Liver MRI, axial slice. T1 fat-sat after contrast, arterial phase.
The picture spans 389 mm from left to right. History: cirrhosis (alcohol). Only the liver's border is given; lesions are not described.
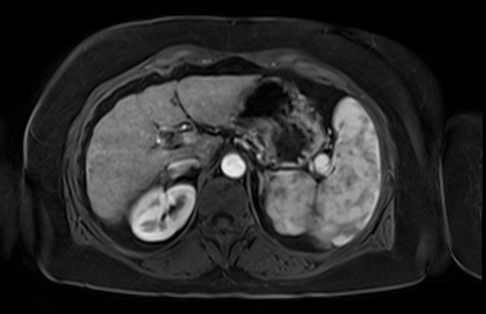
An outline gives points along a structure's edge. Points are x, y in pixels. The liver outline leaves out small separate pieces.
The outline of the liver runs through 245,76 255,77 239,93 230,105 225,121 209,121 194,117 188,111 176,89 169,98 169,101 178,109 182,118 177,122 166,125 159,123 154,117 150,117 148,121 154,127 155,134 152,141 148,144 148,148 150,150 169,152 193,147 203,137 219,139 211,149 207,159 204,160 203,156 199,153 185,154 170,158 154,172 149,182 128,198 115,213 107,215 99,210 92,193 89,180 88,160 90,147 98,125 119,103 129,97 138,96 145,91 157,89 169,83 178,85 190,78.